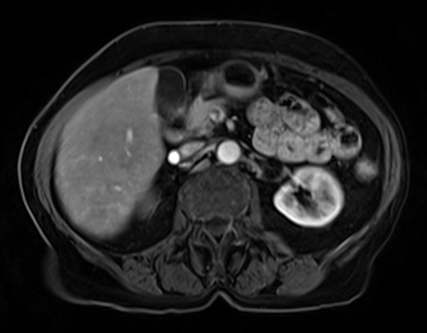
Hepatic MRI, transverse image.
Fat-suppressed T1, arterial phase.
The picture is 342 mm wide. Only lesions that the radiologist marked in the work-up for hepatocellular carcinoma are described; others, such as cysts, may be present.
Impression: No hepatocellular carcinoma was diagnosed in this patient. Known cirrhosis.